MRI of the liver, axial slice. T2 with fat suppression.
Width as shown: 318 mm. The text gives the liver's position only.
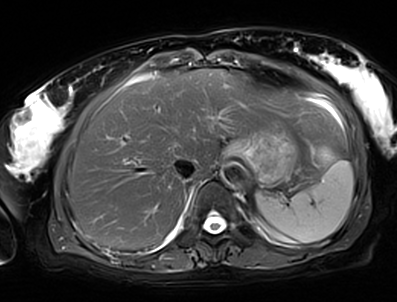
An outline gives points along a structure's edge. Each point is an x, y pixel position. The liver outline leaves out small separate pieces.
Liver outline: (216, 70) (239, 75) (272, 95) (300, 98) (317, 104) (332, 113) (341, 128) (346, 154) (342, 150) (326, 144) (311, 143) (305, 136) (298, 135) (284, 124) (271, 121) (246, 132) (217, 138) (215, 141) (216, 152) (204, 173) (198, 176) (193, 176) (196, 165) (187, 156) (181, 156) (172, 161) (172, 168) (178, 177) (180, 179) (190, 179) (190, 185) (187, 188) (183, 203) (160, 240) (141, 248) (126, 248) (85, 234) (77, 223) (69, 196) (77, 155) (91, 125) (109, 104) (129, 87) (152, 81) (170, 80) (192, 72) (213, 72).